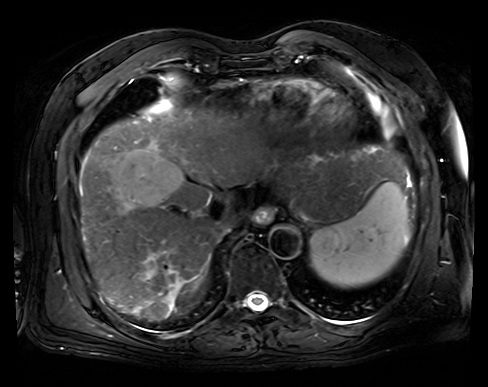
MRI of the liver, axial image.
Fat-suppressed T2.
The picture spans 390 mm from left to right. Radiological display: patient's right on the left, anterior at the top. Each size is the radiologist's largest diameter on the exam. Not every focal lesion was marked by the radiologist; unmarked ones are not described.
- Findings: 70 mm segment 8 lesion. It is slightly brighter than the liver on T2.
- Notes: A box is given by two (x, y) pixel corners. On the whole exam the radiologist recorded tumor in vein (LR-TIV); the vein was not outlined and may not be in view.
- Position: Bounding box of the lesion: (108, 152)-(182, 208).
- Impression: Recorded as hepatocellular carcinoma.